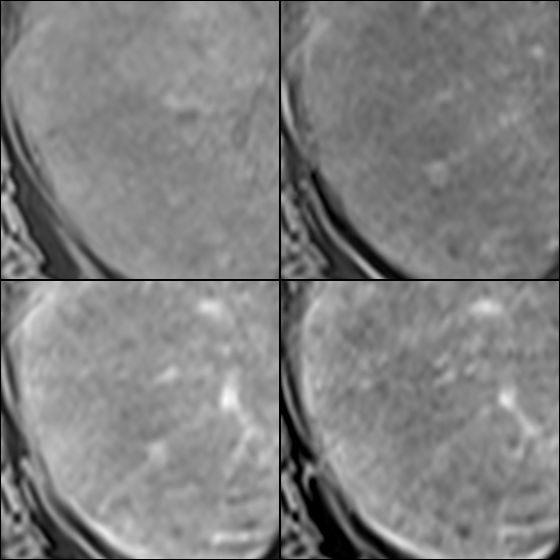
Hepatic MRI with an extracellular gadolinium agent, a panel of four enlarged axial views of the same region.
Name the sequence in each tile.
Top row, left to right: pre-contrast T1; arterial phase. Bottom row: portal venous phase; delayed phase.
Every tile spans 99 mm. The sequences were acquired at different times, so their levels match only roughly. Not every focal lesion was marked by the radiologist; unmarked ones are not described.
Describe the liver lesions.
An 11 mm segment 7 lesion is seen. It enhances more than the liver in the arterial phase. It remains hyperintense to the liver in the portal venous phase without washout and shows no capsule. It has no correlate on pre-contrast T1 or in the delayed phase. Seen only after contrast and without washout or capsule, it fits nodule-like arterial phase hyperenhancement (NAPH).
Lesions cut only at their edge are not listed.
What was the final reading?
11 mm segment 7 lesion. LR-3 (intermediate probability of malignancy). The radiologist's working diagnosis was a dysplastic nodule.